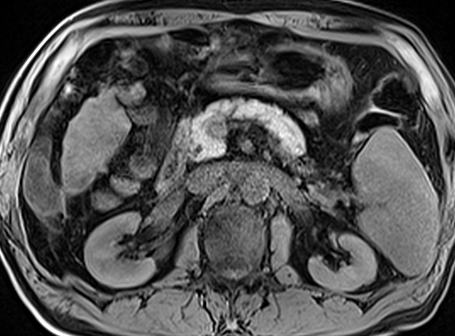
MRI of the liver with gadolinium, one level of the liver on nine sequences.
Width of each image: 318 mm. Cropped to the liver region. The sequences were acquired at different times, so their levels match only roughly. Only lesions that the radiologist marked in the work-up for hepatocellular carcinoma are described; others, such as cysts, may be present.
Image 1 of 9: Unenhanced T1 fat-sat. A 23 mm segment 6 observation is hypointense on pre-contrast T1.
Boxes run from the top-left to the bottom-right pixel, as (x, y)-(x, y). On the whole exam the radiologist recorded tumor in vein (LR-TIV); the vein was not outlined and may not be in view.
Bounding box of the observation: (65, 169)-(92, 190).
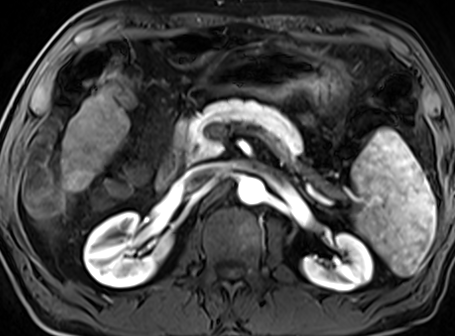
Image 2 of 9: First of three arterial acquisitions.
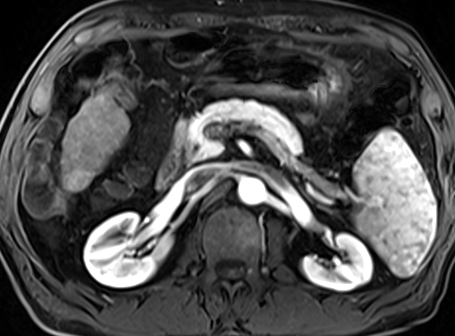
Image 3 of 9: Second of three arterial acquisitions.
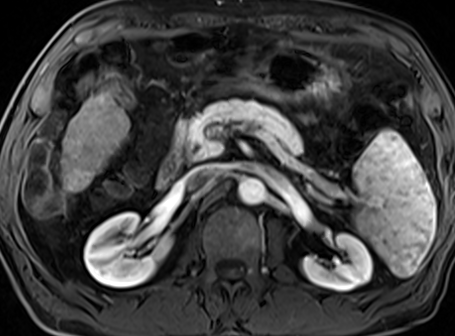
Image 4 of 9: Third of three arterial acquisitions. The observation shows arterial phase hyperenhancement. The observation lies within (63, 172)-(91, 191).
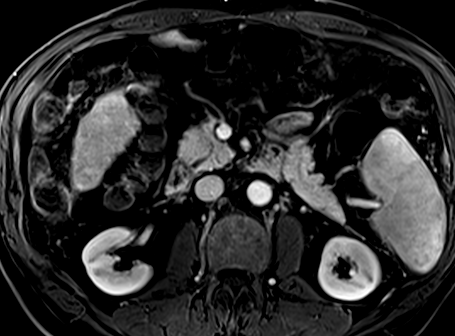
Image 5 of 9: T1 fat-sat after contrast, portal venous phase. The observation shows subtle washout in the portal venous phase and is bordered by an enhancing capsule. The observation lies within (74, 168)-(100, 189).
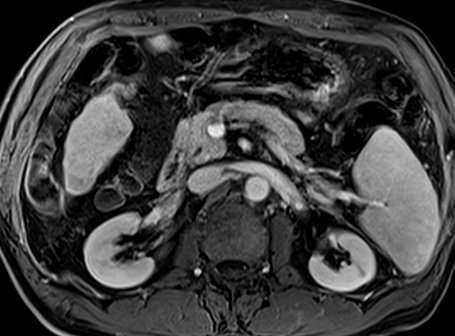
Image 6 of 9: Delayed phase T1 with fat suppression. The observation washes out in the delayed phase. Bounding box of the observation: (65, 174)-(93, 193).
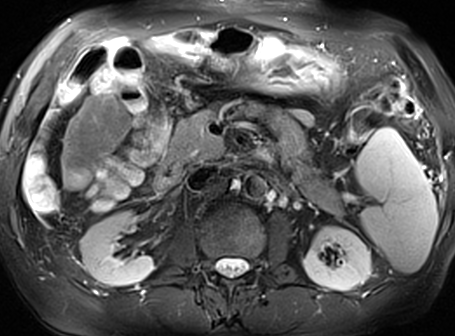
Image 7 of 9: T2 with fat suppression. The observation is hyperintense on T2. Position of the observation: (63, 168)-(92, 190).
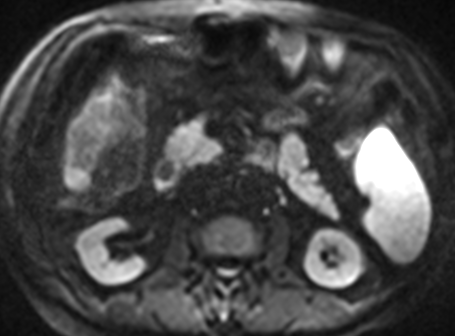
Image 8 of 9: Diffusion-weighted, high b-value, b800. The observation has high signal on high b-value diffusion. Position of the observation: (63, 169)-(91, 191).
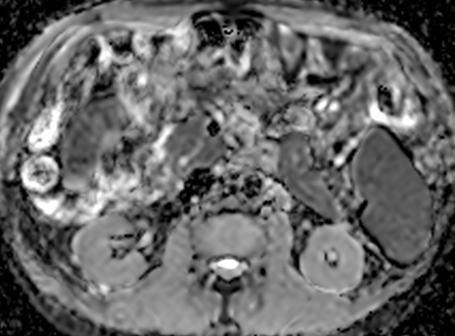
Image 9 of 9: Apparent diffusion coefficient map. The observation can be seen on the ADC map. Position of the observation: (67, 158)-(91, 176).
- Impression: Observation of 23 mm in segment 6. Recorded diagnosis: HCC.